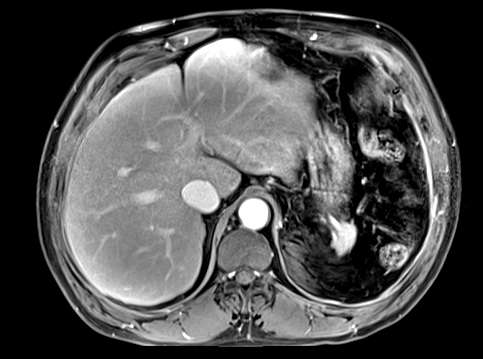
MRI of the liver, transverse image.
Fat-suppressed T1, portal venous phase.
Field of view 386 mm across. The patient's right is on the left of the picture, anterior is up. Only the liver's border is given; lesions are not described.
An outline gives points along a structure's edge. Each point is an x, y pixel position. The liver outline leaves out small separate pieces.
The liver's border passes through 227,44 235,44 255,65 279,79 295,83 304,92 304,109 288,135 286,162 281,166 265,170 252,170 240,166 211,146 201,144 199,149 200,153 205,158 220,164 231,172 236,173 237,180 226,193 221,193 210,177 205,175 191,175 181,183 177,190 177,200 187,210 196,213 198,216 199,252 193,276 181,289 165,298 155,301 138,301 109,292 95,282 85,269 78,256 69,225 69,199 71,189 85,146 109,107 134,87 161,75 170,68 174,68 177,84 183,91 187,84 187,74 191,61 197,55 211,47.